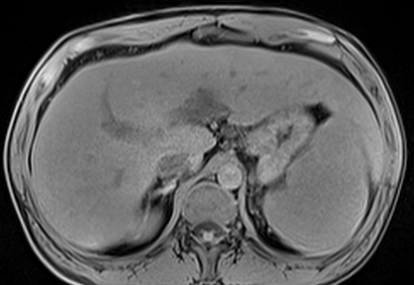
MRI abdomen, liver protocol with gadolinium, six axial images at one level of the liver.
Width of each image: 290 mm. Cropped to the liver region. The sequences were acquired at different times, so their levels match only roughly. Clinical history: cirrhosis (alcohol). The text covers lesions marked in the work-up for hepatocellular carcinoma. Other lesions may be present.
Image 1 of 6: Fat-suppressed T1 before contrast.
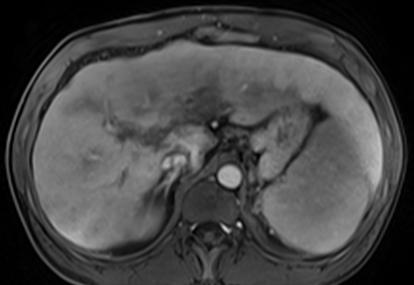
Image 2 of 6: Early after contrast, first of three in one breath-hold.
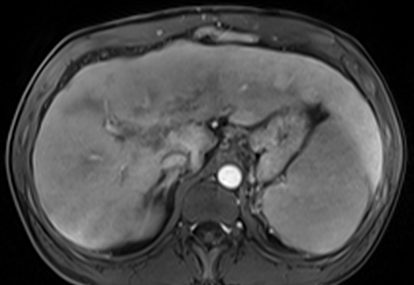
Image 3 of 6: Early after contrast, second of three in one breath-hold.
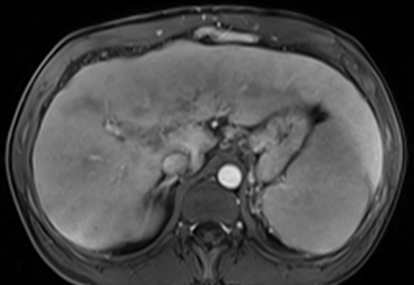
Image 4 of 6: Early after contrast, third of three in one breath-hold.
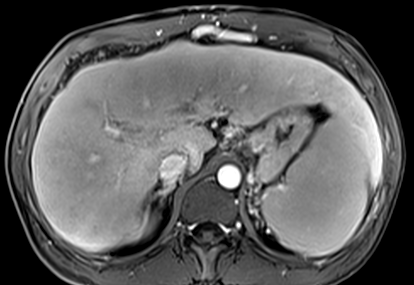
Image 5 of 6: Fat-suppressed T1, portal venous phase.
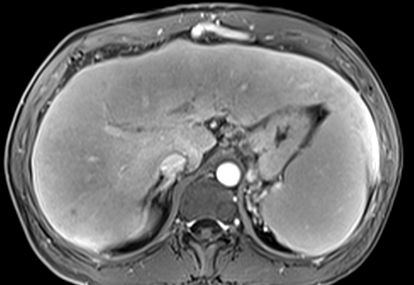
Image 6 of 6: Delayed phase T1 with fat suppression.
- Impression: This patient had no HCC.